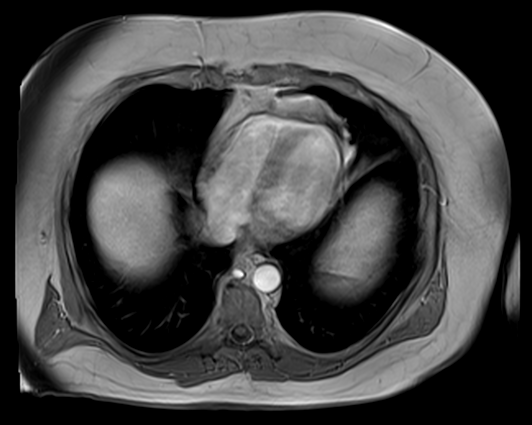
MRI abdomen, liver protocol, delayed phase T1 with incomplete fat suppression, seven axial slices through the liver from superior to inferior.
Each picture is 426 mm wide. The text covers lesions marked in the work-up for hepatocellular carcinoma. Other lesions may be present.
(1/7)
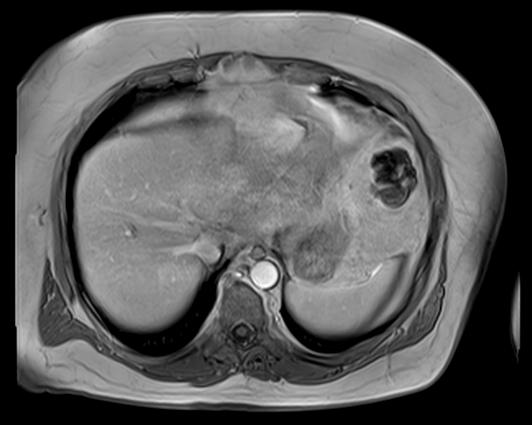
(2/7)
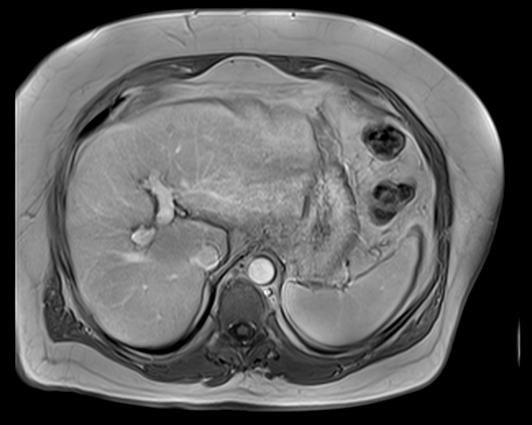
(3/7)
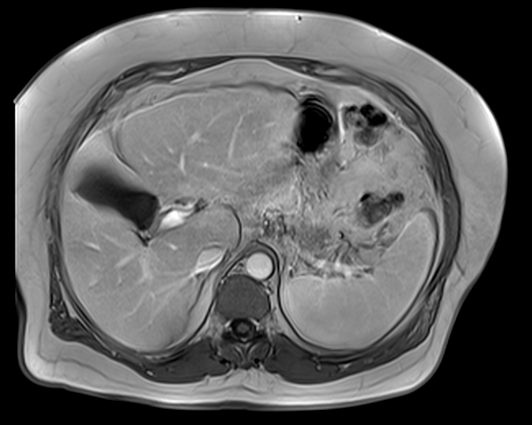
(4/7)
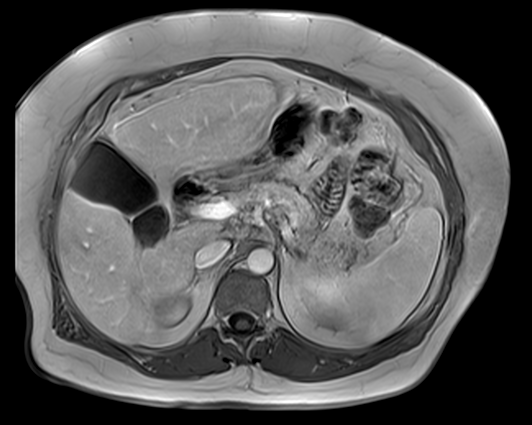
(5/7)
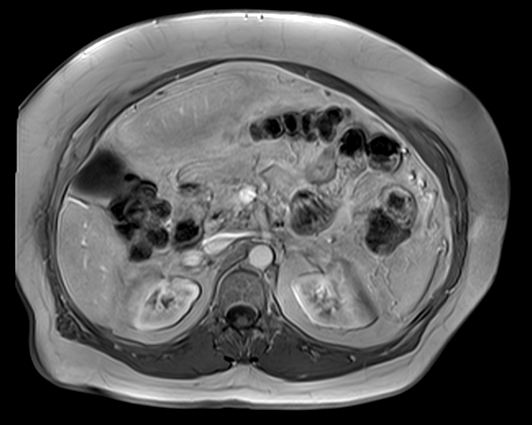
(6/7)
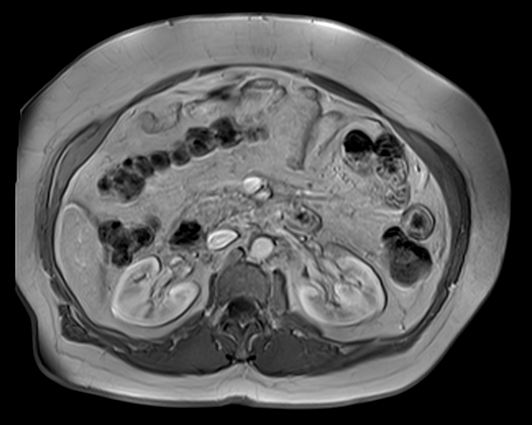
(7/7)
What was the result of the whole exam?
No HCC was found on this exam. Known cirrhosis.